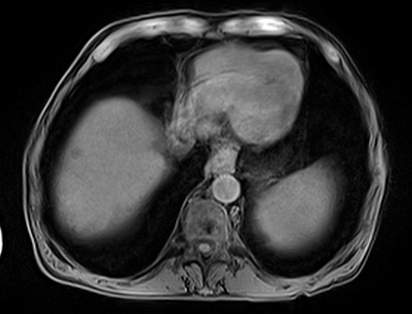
Hepatic MRI, fat-suppressed T1 before contrast, series of seven axial images through the liver, cranial to caudal.
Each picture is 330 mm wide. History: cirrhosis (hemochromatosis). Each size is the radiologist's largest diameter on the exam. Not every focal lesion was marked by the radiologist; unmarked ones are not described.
1. A 1.2 cm segment VII lesion is hypointense on pre-contrast T1.
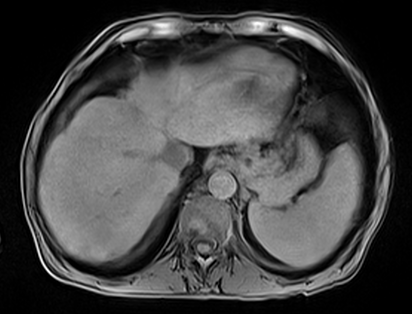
2.
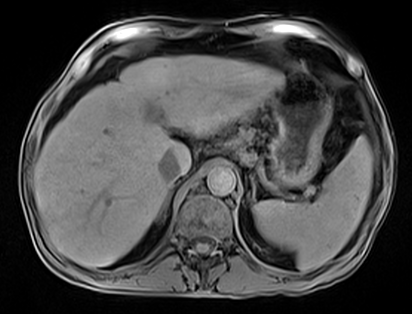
3.
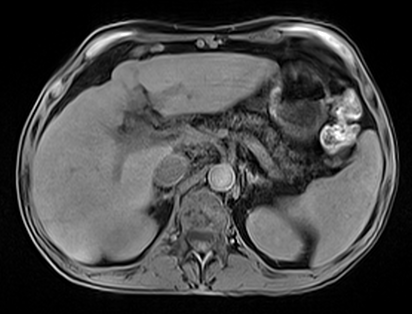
4.
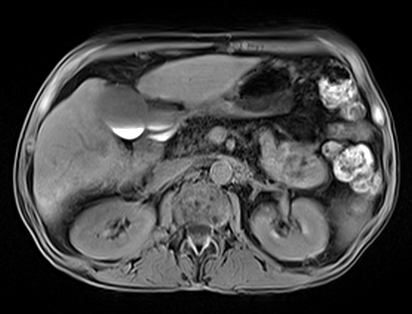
5. A lesion of 1.5 cm in segment V has low signal on pre-contrast T1.
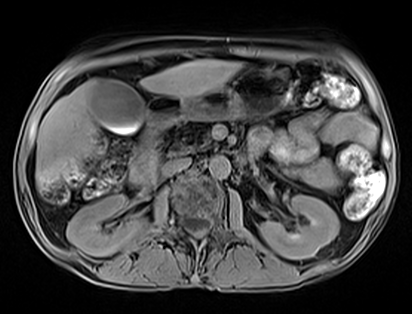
6.
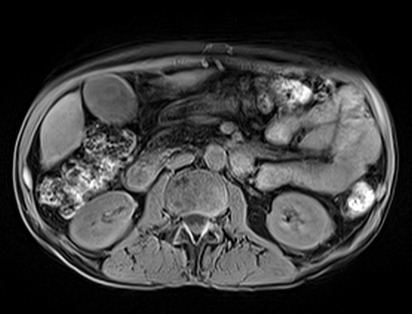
7.
Reading: The lesion of 1.0 cm in segment VI is not visible on pre-contrast T1.
Impression: Marked on the whole exam (three): lesion of 1.2 cm in segment VII, LR-4, presumed dysplastic nodule; lesion of 1.5 cm in segment V, LR-4, biopsy-proven HCC; lesion of 1.0 cm in segment VI, LR-4, presumed dysplastic nodule. Multiple tumors, early stage by the Barcelona criteria. The radiologist recorded mild cirrhotic distortion and varices as a sign of portal hypertension.